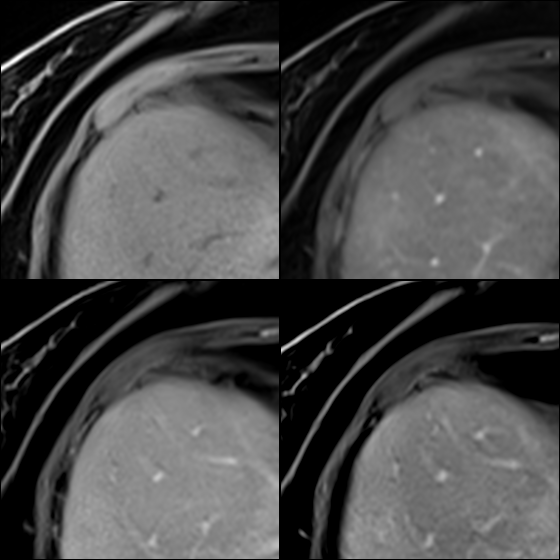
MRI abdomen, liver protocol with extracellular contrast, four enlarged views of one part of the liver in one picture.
Tiles from left to right. Upper row: pre-contrast T1; arterial phase. Lower row: portal venous phase; delayed phase.
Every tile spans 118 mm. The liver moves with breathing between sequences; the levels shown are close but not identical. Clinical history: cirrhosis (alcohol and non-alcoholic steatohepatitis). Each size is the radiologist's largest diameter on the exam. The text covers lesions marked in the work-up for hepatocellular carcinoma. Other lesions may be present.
Impression: No HCC was found on this exam.